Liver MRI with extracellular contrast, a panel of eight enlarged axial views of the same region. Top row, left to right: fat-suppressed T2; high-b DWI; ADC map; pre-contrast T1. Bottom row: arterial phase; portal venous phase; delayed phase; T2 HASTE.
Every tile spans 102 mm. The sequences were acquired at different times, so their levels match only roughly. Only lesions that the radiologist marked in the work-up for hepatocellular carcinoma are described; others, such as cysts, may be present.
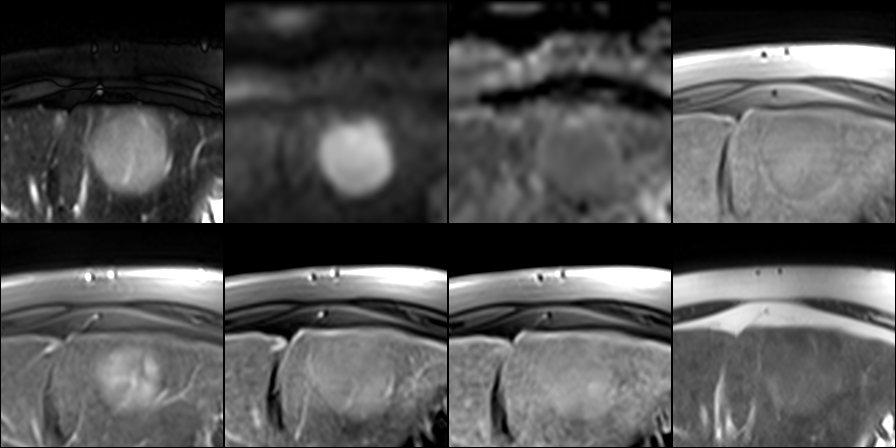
There is an observation of 4.2 cm in segment 3. It is brighter than the liver on T2. It is markedly hyperintense on high b-value diffusion. It is visible on the ADC map. It is about isointense to the liver on pre-contrast T1. It is hyperenhancing in the arterial phase. It is brighter than the liver in the portal venous phase. It has nearly the same signal as the liver in the delayed phase. An enhancing capsule was recorded for this lesion. Washout was recorded for this lesion and is subtle at most on these views.
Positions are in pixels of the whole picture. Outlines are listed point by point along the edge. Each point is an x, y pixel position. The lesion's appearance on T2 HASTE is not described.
Outline of the observation on the fat-suppressed T2 tile: (133, 117) (148, 117) (162, 127) (166, 138) (163, 171) (159, 180) (145, 190) (112, 189) (94, 168) (94, 143) (106, 127) (116, 121). Major features: arterial phase hyperenhancement, washout and an enhancing capsule. LI-RADS LR-5. Diagnosed as hepatocellular carcinoma on imaging.